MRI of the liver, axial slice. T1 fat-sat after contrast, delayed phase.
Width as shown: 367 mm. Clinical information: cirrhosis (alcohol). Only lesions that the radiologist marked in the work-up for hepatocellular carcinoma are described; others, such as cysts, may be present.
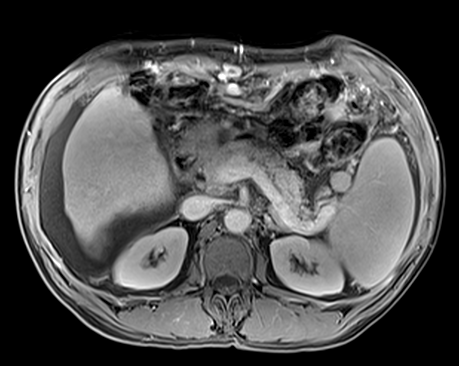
{"findings": "A nodule of 18 mm in segment V is seen. It shows washout in the delayed phase. It is cut away from its widest part here. An enhancing capsule in the delayed phase was recorded for this lesion."}